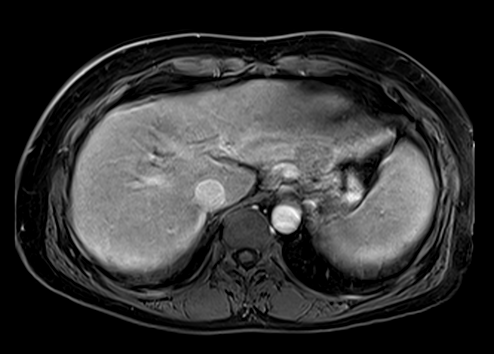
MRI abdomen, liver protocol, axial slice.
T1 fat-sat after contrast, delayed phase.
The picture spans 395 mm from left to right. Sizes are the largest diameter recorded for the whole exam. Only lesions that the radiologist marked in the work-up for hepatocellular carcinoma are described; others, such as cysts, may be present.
Description: This image shows a 37 mm segment 2 lesion. It has nearly the same signal as the liver in the delayed phase. Washout in the delayed phase was recorded for this lesion and is subtle at most on this image.
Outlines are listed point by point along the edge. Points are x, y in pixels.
Outline of the lesion: (307, 139) (319, 139) (334, 148) (336, 157) (328, 171) (306, 172) (300, 169) (292, 160) (292, 150) (295, 145).
Impression: On the whole exam it was read as LI-RADS LR-5. Diagnosed as hepatocellular carcinoma on imaging.